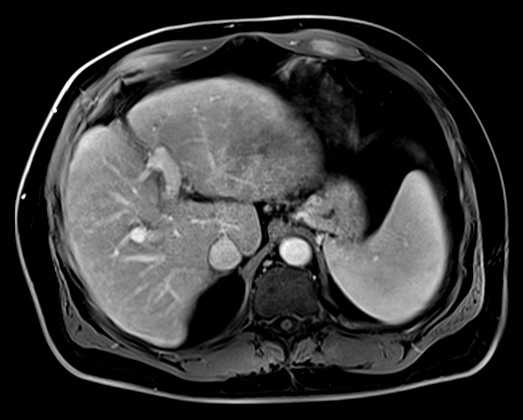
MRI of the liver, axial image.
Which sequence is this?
T1 fat-sat after contrast, portal venous phase.
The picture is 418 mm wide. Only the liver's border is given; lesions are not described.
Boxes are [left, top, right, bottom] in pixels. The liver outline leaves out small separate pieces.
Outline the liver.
The liver lies within [71, 126, 259, 344]. A separate part of the liver in this plane: [129, 82, 317, 198].